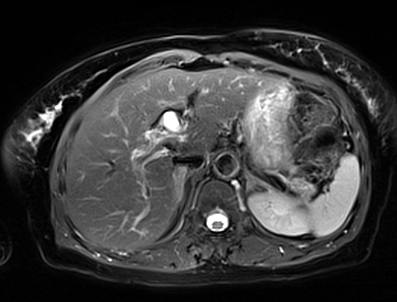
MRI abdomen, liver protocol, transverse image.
T2 fat-sat.
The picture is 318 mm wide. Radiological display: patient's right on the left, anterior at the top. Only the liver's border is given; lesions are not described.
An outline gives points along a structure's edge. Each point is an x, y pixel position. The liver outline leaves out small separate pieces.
The outline of the liver runs through 169,69 176,69 189,74 204,74 216,70 231,69 251,75 266,75 281,79 266,86 247,99 231,117 218,127 207,147 199,152 191,151 190,138 196,122 196,100 199,97 200,90 198,88 193,89 187,95 186,101 181,105 166,106 151,122 151,124 148,125 143,135 142,144 137,147 129,157 135,163 142,166 166,159 170,160 171,164 175,168 186,167 180,195 175,203 169,222 157,234 144,242 101,242 94,237 89,236 76,226 71,220 66,208 66,181 68,179 71,156 77,136 88,119 108,99 138,81 154,77.